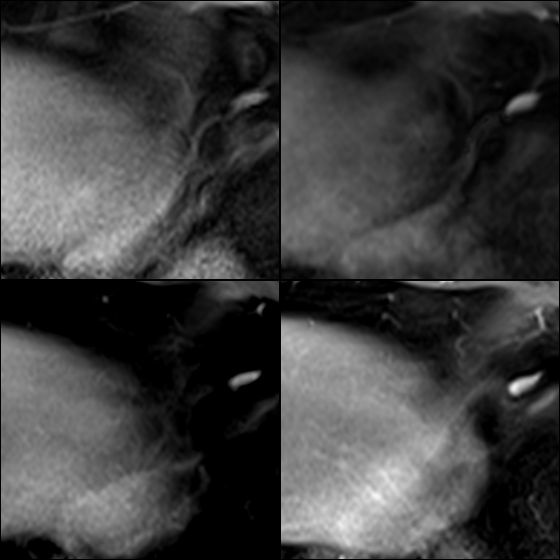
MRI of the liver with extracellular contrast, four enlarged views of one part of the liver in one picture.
Top row, left to right: pre-contrast T1; arterial phase. Bottom row: portal venous phase; delayed phase.
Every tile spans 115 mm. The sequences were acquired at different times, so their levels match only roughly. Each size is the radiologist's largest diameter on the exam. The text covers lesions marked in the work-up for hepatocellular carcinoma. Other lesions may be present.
{"impression": "This patient had no HCC. Background: cirrhosis."}